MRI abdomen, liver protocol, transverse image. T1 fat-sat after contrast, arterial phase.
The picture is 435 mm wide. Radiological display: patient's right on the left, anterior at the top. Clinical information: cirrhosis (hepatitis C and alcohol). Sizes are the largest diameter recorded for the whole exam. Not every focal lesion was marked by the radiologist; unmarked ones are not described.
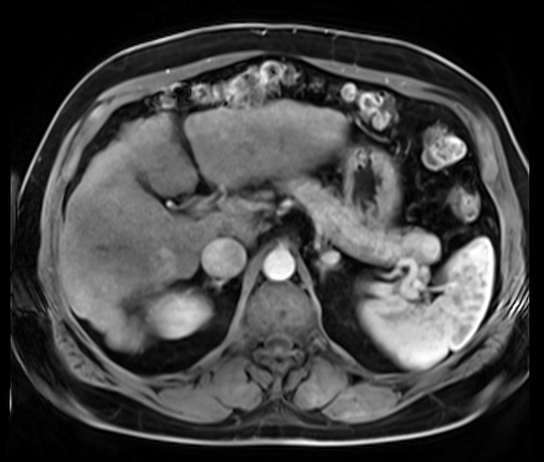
An observation of 32 mm in segment VI is seen. It enhances more than the liver in the arterial phase.